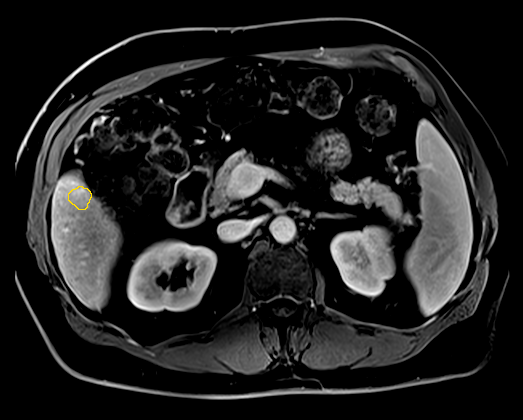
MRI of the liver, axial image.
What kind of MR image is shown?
Fat-suppressed T1, delayed phase.
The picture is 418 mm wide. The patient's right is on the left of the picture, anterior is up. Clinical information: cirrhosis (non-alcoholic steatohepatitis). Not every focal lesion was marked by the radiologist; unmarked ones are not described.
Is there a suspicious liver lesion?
A lesion of 1.8 cm in segment 5 is seen. It shows no washout in the delayed phase and shows no capsule.
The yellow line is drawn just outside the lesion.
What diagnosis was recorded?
Reading of the full exam: LI-RADS category LR-4 (probably HCC). The radiologist's working diagnosis was a dysplastic nodule.